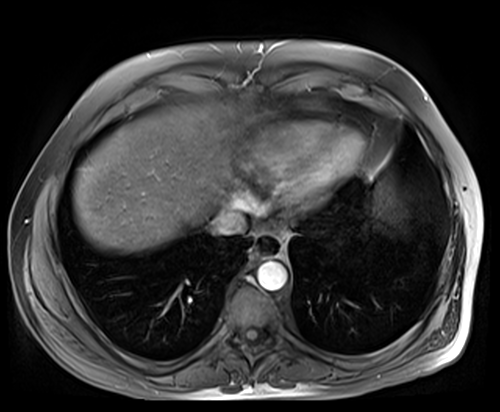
Liver MRI, T1 fat-sat after contrast, arterial phase, seven axial slices through the liver from superior to inferior.
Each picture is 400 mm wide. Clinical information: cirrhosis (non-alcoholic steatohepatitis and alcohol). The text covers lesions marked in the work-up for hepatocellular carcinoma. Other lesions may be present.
Image 1 of 7
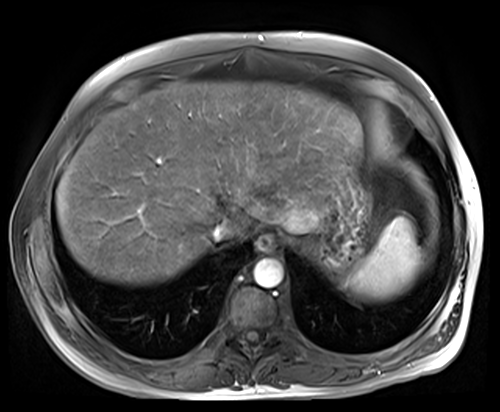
Image 2 of 7: A 28 mm nodule in segment 2 shows arterial phase hyperenhancement.
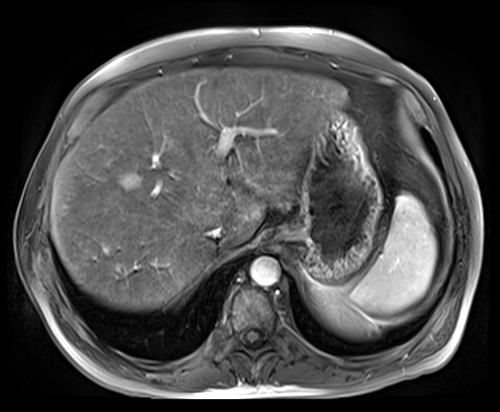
Image 3 of 7: A 17 mm segment 8 nodule shows arterial phase hyperenhancement.
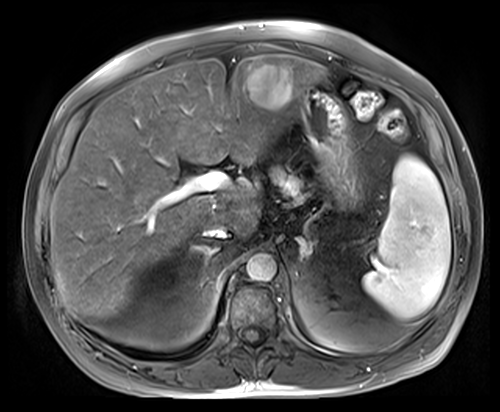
Image 4 of 7: A 42 mm segment 3 mass shows arterial phase hyperenhancement.
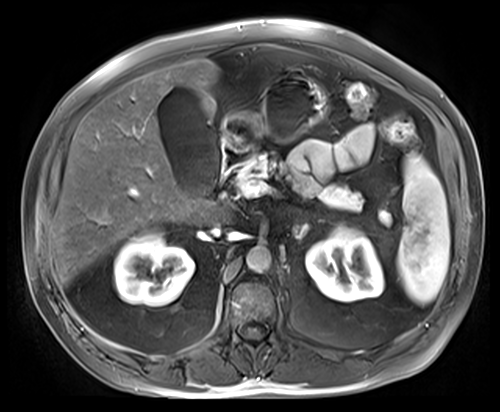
Image 5 of 7
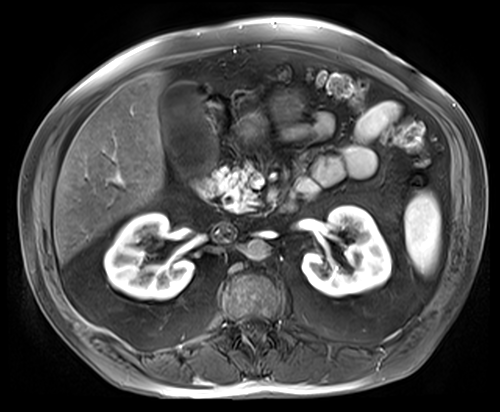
Image 6 of 7
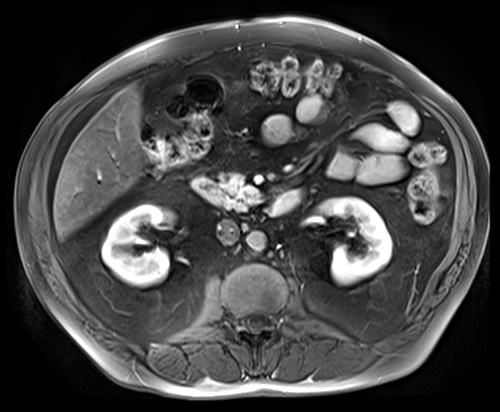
Image 7 of 7
Three lesions marked on this exam: nodule of 17 mm in segment 8, LR-3, presumed dysplastic nodule; mass of 42 mm in segment 3, LR-5, HCC by imaging; 28 mm nodule in segment 2, LR-5, HCC by imaging. Recorded pattern: multiple tumors; Barcelona criteria: beyond early stage. Background liver as recorded for the exam: mild cirrhotic distortion.